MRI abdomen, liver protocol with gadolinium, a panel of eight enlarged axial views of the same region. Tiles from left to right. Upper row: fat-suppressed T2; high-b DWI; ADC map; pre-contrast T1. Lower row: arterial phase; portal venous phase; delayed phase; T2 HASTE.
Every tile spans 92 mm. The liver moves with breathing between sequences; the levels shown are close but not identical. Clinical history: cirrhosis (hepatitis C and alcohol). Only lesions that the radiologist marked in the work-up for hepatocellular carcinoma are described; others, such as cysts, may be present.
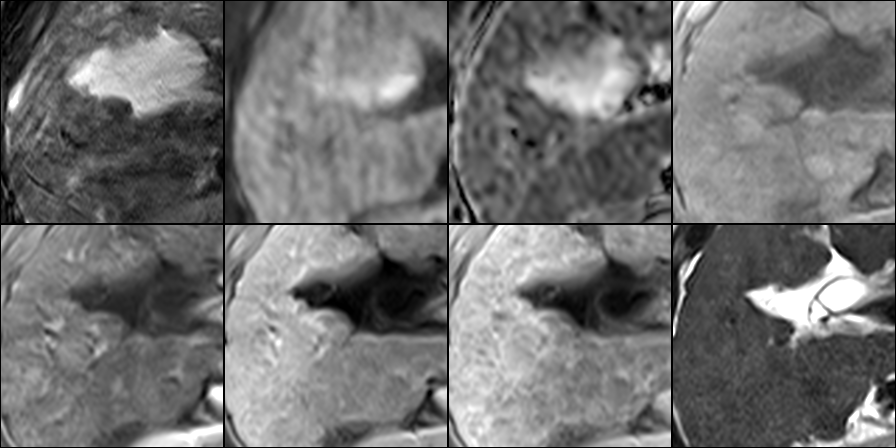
There is a 16 mm lesion in segment V. It is mildly hyperintense on pre-contrast T1. It is brighter than the liver in the arterial phase. It cannot be told from the liver on T2, on high b-value diffusion, on the ADC map, in the portal venous phase or in the delayed phase. There is no restricted diffusion.
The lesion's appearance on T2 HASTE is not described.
Major features: arterial phase hyperenhancement. LR-3, intermediate probability of malignancy. The radiologist's working diagnosis was a dysplastic nodule.